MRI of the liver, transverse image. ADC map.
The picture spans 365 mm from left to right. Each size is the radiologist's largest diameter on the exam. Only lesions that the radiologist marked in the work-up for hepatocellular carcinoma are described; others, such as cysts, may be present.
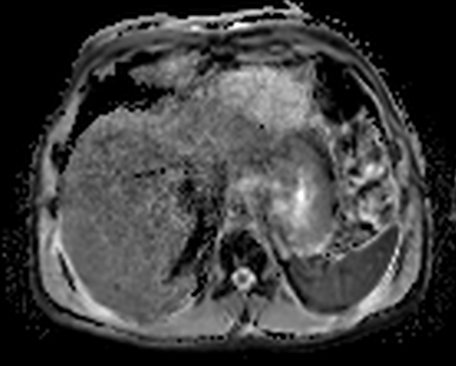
Conclusion: This patient had no HCC. No cirrhosis was recorded.